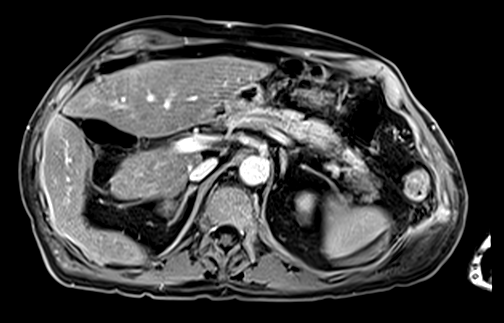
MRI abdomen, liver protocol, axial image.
Delayed phase T1 with fat suppression.
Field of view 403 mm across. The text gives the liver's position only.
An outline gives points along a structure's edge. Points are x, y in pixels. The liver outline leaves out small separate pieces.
The outline of the liver runs through 161,58 236,58 238,60 261,60 268,65 257,81 230,97 217,112 195,123 188,123 160,134 132,134 97,118 70,118 86,135 89,146 89,172 84,189 84,216 86,220 91,225 137,241 150,252 150,254 131,262 103,262 92,259 58,230 45,208 37,180 39,145 42,132 52,116 63,113 63,107 73,95 104,74 119,69 142,68 150,61. A separate part of the liver in this plane: 162,153 182,154 184,156 200,158 198,163 189,167 185,184 180,187 175,187 169,193 169,211 164,209 161,206 161,203 155,199 116,200 113,197 111,183 119,169 119,166 125,158 129,156 147,156 149,154.